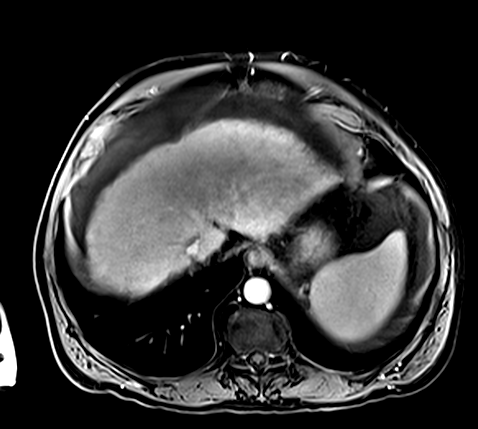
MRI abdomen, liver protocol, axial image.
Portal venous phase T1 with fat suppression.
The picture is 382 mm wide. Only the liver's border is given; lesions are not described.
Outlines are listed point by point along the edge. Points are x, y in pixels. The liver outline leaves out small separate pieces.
The outline of the liver runs through 219,125 247,125 249,127 258,128 260,130 265,130 288,138 309,153 329,173 332,174 332,183 317,193 301,208 290,214 283,221 263,234 253,234 233,224 228,224 222,219 214,216 210,218 209,222 211,226 221,234 221,237 216,243 207,252 204,252 202,250 202,239 204,234 202,230 199,229 188,237 181,247 180,255 186,261 186,265 164,281 146,290 116,290 104,285 94,275 89,265 89,260 87,258 87,244 89,242 92,219 110,188 134,171 151,155 161,150 168,150 181,145 187,140 193,138 202,130 217,127.